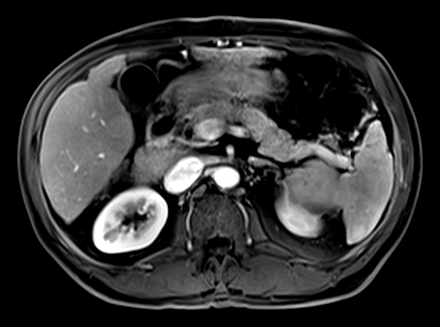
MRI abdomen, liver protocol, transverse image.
Portal venous phase T1 with fat suppression.
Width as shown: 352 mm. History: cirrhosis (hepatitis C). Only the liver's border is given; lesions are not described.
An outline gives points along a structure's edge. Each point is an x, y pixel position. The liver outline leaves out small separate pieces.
The liver's border passes through 121,55 125,56 125,64 115,79 115,89 135,116 135,146 130,158 118,168 118,172 105,180 98,188 90,203 85,208 79,221 66,222 55,208 49,204 49,200 45,195 44,187 42,185 42,170 40,168 40,118 50,101 57,93 59,87 63,85 82,84 96,69. A separate part of the liver in this plane: 195,48 281,48 286,50 286,52 266,63 217,63 214,61 202,61 196,57 192,53 192,50.